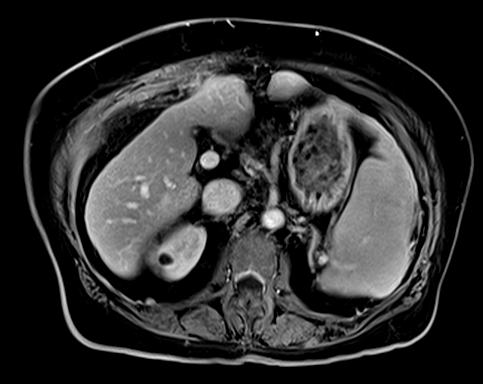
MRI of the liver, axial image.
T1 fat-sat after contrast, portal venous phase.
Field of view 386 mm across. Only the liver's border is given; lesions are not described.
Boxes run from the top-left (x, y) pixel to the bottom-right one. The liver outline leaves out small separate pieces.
The liver lies within (87, 77) to (249, 273). Another part of it: (270, 73) to (307, 98).